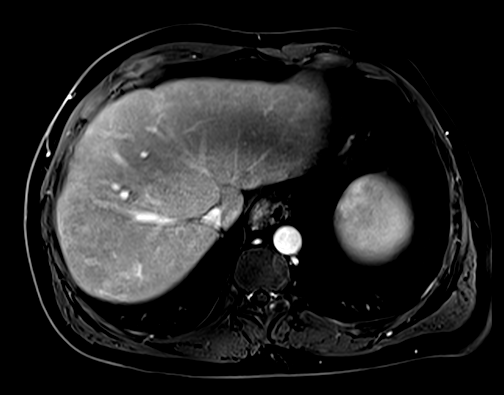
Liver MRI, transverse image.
Portal venous phase T1 with fat suppression.
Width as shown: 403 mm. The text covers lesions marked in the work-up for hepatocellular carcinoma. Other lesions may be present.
Conclusion: No hepatocellular carcinoma was diagnosed in this patient. The liver is cirrhotic.